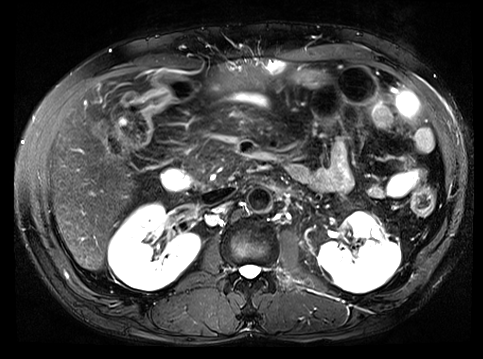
MRI of the liver, axial image.
T2 with fat suppression.
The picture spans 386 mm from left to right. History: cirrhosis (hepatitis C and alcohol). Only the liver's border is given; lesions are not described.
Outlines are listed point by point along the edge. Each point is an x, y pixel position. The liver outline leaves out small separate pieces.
The liver's border passes through (72, 112) (83, 130) (95, 141) (105, 157) (112, 162) (121, 165) (127, 181) (127, 198) (122, 208) (111, 221) (107, 230) (103, 248) (103, 257) (99, 265) (89, 265) (85, 263) (74, 252) (58, 220) (55, 210) (55, 154) (58, 140).